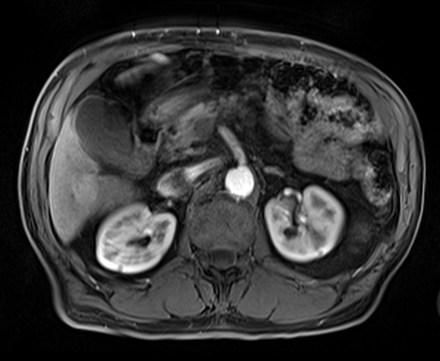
Hepatic MRI, axial slice.
Fat-suppressed T1, arterial phase.
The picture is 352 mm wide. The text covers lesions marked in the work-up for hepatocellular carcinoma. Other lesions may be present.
Description: This image shows a 30 mm observation in segment V. It is brighter than the liver in the arterial phase.
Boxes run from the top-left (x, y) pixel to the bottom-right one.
The observation lies within (72, 172) to (98, 206).
Conclusion: With all sequences, the radiologist's category is LR-5, definitely HCC. Diagnosed as hepatocellular carcinoma on imaging.